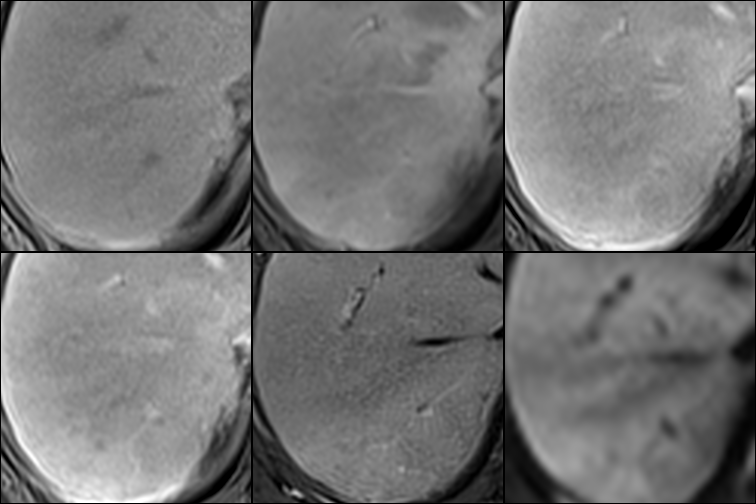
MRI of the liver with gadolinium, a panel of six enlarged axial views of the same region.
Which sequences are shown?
Top row, left to right: pre-contrast T1; early post-contrast T1; portal venous phase. Bottom row: delayed phase; fat-suppressed T2; high-b DWI.
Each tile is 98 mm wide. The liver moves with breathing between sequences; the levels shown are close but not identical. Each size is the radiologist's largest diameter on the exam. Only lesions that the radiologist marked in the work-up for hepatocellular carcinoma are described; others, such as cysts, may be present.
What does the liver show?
This patient had no HCC. The liver is cirrhotic.